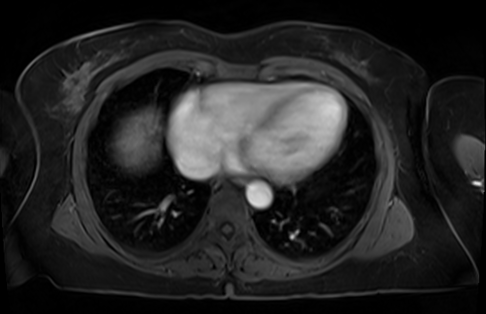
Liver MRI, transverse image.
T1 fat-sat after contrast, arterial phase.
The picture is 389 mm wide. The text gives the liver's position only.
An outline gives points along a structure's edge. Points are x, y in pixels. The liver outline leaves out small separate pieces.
The outline of the liver runs through 156,111 160,115 160,121 158,126 159,142 154,160 147,165 129,164 124,158 122,150 122,142 127,130 141,116.